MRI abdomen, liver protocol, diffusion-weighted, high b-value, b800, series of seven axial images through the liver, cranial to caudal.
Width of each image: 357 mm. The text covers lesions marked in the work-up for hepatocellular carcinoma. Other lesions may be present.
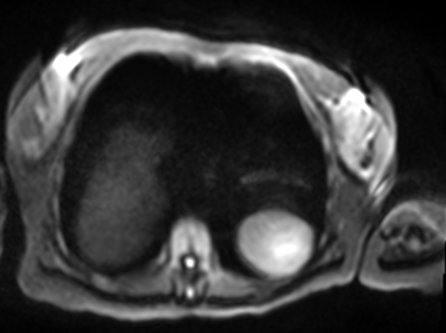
Image 1
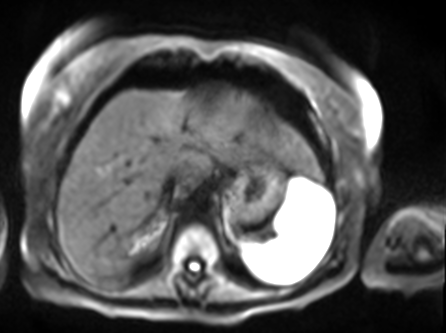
Image 2: A 12 mm nodule in segment 8 is slightly brighter than the liver on high b-value diffusion.
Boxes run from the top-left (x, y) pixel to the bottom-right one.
The nodule lies within (96, 165) to (110, 177).
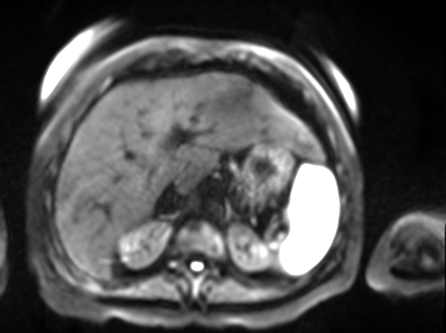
Image 3
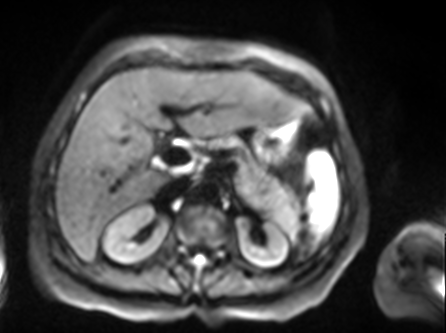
Image 4
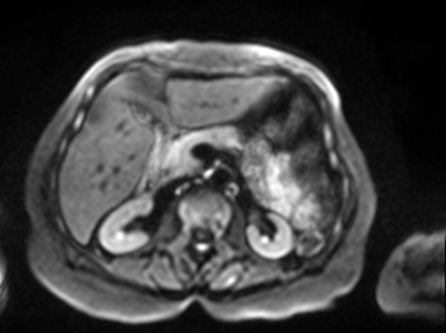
Image 5
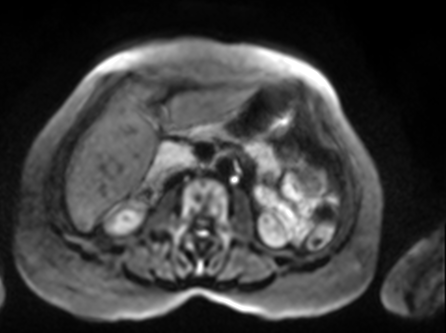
Image 6
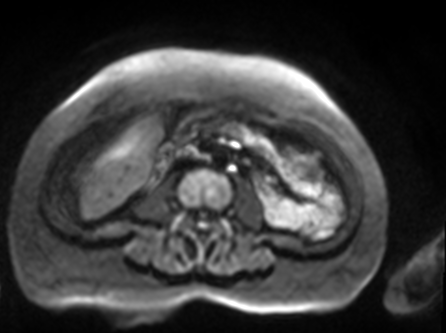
Image 7
Impression: Marked on the whole exam (one): 12 mm segment 8 nodule, LR-4, biopsy-proven HCC. Single tumor, very early stage by the Barcelona criteria. Known cirrhosis. The radiologist recorded mild cirrhotic distortion and varices as a sign of portal hypertension.